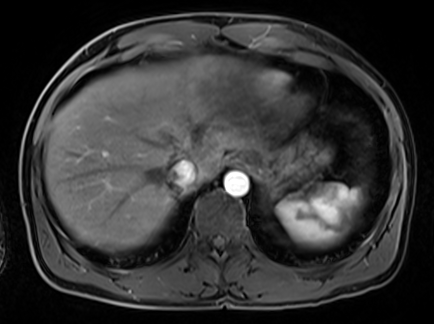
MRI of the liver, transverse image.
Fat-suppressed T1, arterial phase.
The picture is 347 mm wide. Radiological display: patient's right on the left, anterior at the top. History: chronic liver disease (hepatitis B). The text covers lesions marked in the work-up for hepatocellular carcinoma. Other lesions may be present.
Conclusion: This patient had no HCC.
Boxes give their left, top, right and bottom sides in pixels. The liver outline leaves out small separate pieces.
The liver lies within left=47, top=56, right=267, bottom=248.